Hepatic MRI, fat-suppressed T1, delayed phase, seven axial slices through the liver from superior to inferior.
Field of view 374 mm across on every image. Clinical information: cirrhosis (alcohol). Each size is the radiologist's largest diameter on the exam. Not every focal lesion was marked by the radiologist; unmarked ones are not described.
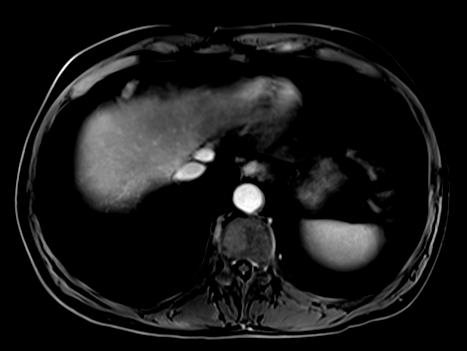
Image 1
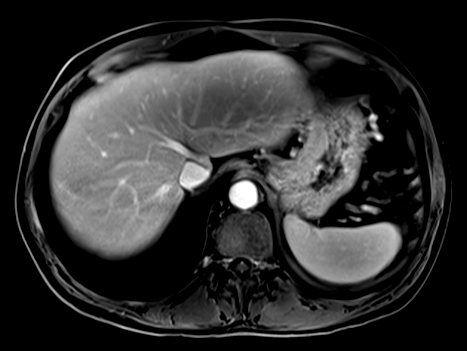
Image 2
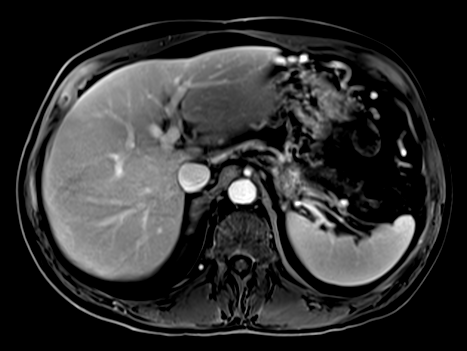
Image 3
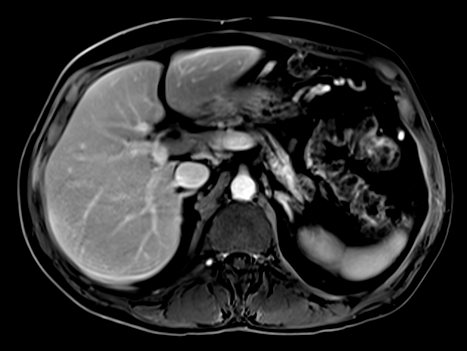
Image 4
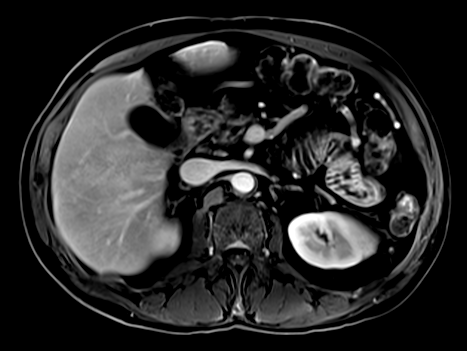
Image 5
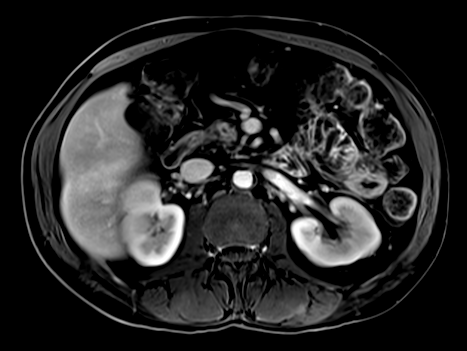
Image 6
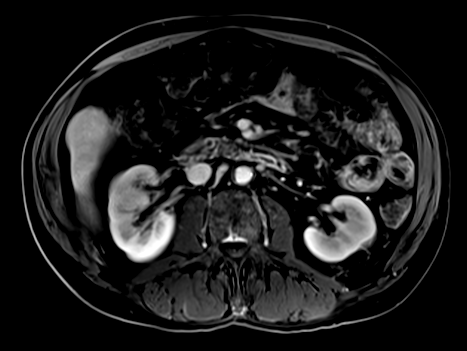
Image 7
- Impression: No HCC was found on this exam.